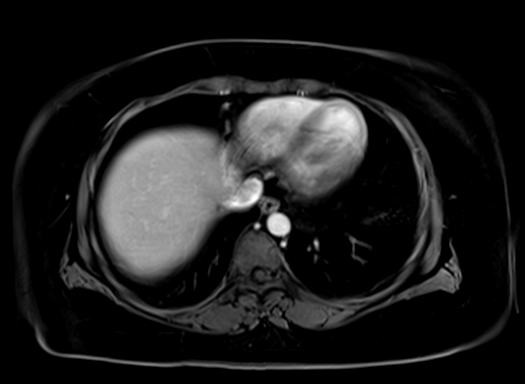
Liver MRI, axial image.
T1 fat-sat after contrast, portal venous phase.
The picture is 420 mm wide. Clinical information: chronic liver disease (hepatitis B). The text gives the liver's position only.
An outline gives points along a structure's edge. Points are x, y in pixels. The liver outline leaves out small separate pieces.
Liver outline: 163,128 214,128 229,143 237,158 247,168 247,170 258,179 260,183 260,192 251,201 240,204 232,209 228,209 220,214 207,229 201,243 188,261 179,268 173,276 162,284 145,286 135,283 127,273 122,273 113,263 112,256 103,238 102,230 97,224 97,202 105,171 112,156 137,136 148,131 156,131.